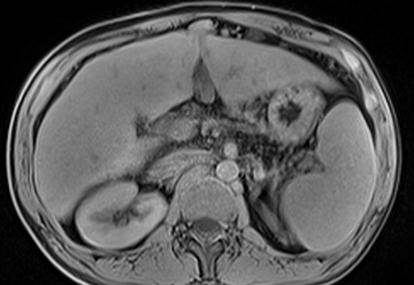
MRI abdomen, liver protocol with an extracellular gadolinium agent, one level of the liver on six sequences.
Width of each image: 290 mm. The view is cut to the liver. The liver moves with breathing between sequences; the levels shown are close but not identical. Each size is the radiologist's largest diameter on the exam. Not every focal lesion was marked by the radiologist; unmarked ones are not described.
1. Pre-contrast T1 with fat suppression.
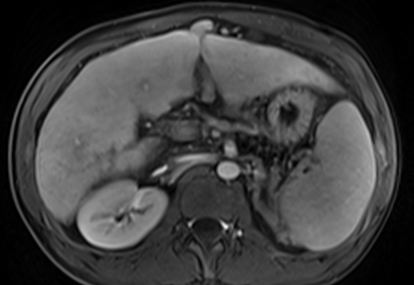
2. First of three early post-contrast acquisitions.
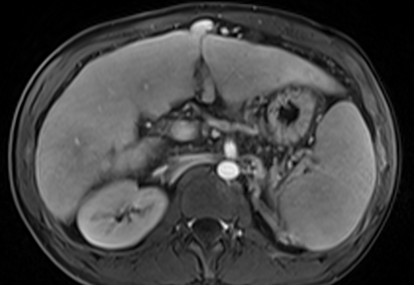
3. Second of three early post-contrast acquisitions.
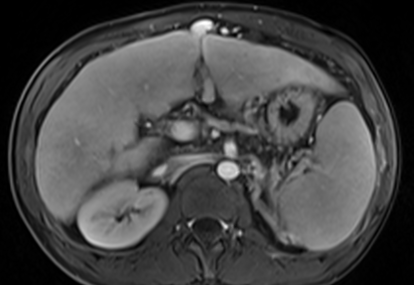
4. Early after contrast, third of three in one breath-hold.
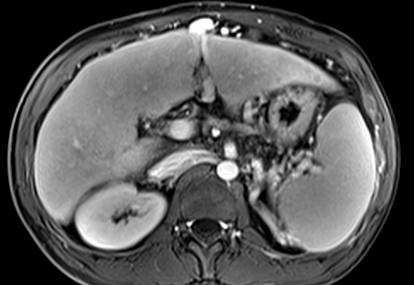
5. T1 fat-sat after contrast, portal venous phase.
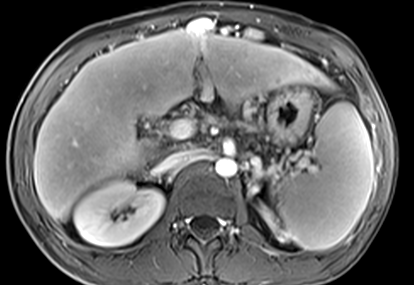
6. Delayed phase T1 with fat suppression.
This patient had no HCC. The liver is cirrhotic.